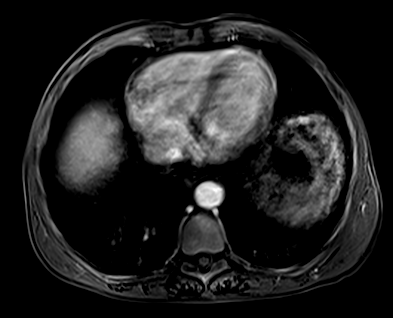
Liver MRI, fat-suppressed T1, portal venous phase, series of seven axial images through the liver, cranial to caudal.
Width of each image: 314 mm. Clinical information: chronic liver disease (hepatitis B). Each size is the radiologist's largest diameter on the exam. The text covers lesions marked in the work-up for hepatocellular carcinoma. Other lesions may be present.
Image 1
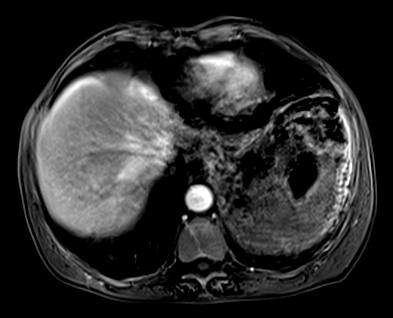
Image 2
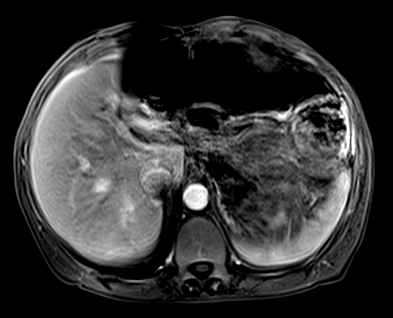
Image 3
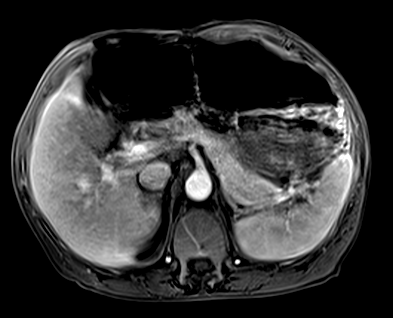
Image 4
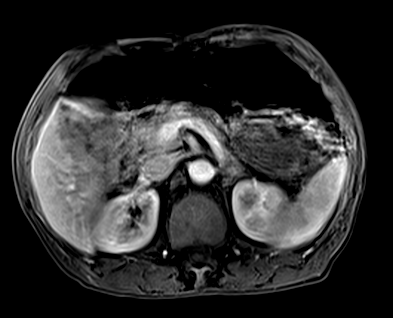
Image 5
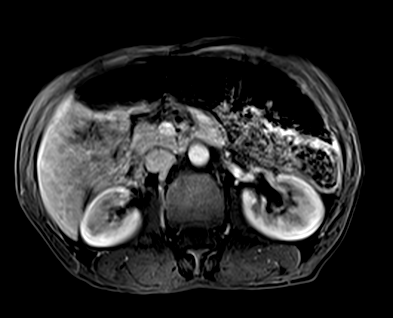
Image 6
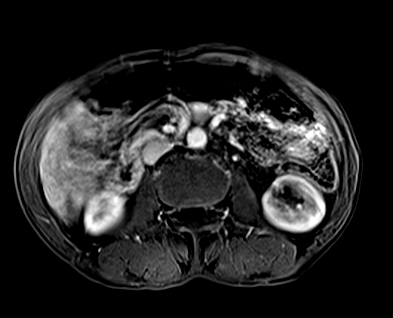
Image 7
- Impression: No HCC was found on this exam.